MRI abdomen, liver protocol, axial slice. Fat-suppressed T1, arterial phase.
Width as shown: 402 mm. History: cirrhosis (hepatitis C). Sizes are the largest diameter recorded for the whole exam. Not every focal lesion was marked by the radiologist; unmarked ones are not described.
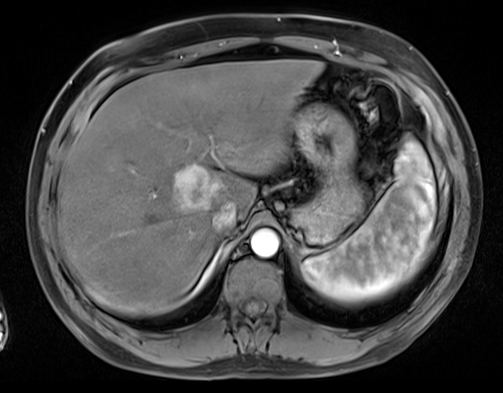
Findings: Mass of 70 mm in segment I. It shows arterial phase hyperenhancement. It is cut away from its widest part here.
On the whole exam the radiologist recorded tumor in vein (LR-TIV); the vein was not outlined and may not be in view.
Impression: Recorded diagnosis: HCC.